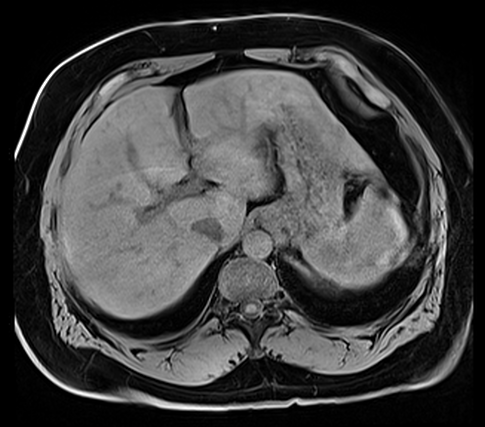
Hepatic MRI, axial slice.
Unenhanced T1 fat-sat.
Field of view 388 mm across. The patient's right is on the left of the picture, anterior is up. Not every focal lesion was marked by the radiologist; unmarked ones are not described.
No hepatocellular carcinoma was diagnosed in this patient. Background: cirrhosis.